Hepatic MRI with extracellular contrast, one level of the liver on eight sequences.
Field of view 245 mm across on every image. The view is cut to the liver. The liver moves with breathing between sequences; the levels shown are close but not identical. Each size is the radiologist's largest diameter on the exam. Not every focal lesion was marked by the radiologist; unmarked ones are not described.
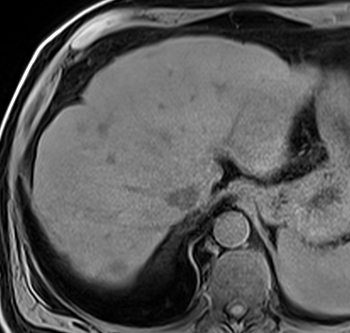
1. Pre-contrast T1 with fat suppression. A 15 mm segment VII lesion has low signal on pre-contrast T1.
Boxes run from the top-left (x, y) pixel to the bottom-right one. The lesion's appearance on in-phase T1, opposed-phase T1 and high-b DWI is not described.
Position of the lesion in segment VII: (110, 261) to (127, 275).
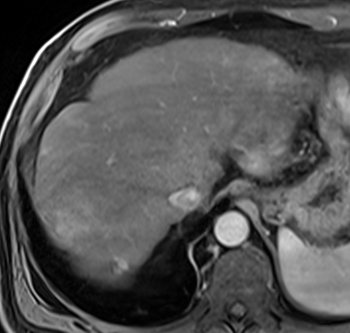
2. Fat-suppressed T1, arterial phase. The lesion in segment VII is brighter than the liver in the arterial phase. Position of the lesion in segment VII: (112, 260) to (127, 275).
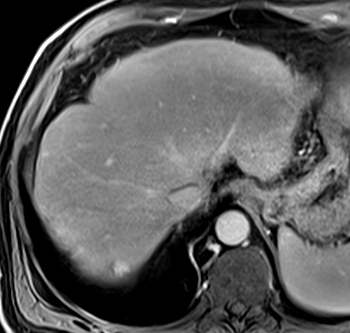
3. Portal venous phase T1 with fat suppression. The lesion in segment VII remains hyperintense to the liver in the portal venous phase without washout and shows no capsule. The lesion in segment VII lies within (111, 259) to (129, 275).
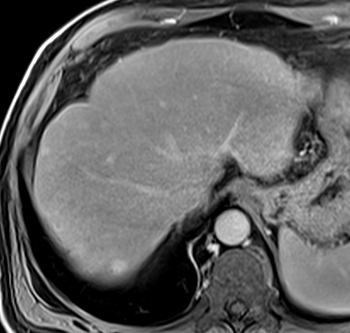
4. T1 fat-sat after contrast, delayed phase. The lesion in segment VII remains hyperintense to the liver in the delayed phase without washout. Bounding box of the lesion in segment VII: (111, 259) to (127, 272).
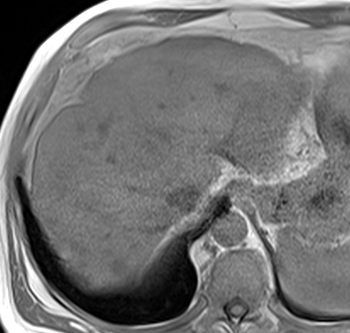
5. In-phase T1.
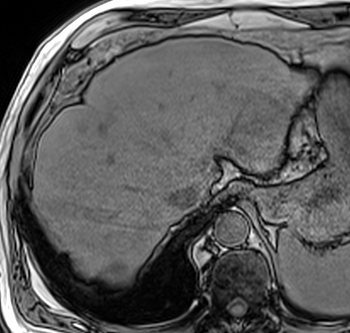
6. Opposed-phase T1.
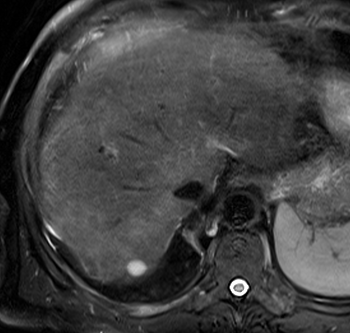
7. Fat-suppressed T2. The lesion in segment VII is markedly hyperintense on T2. Position of the lesion in segment VII: (127, 259) to (146, 275).
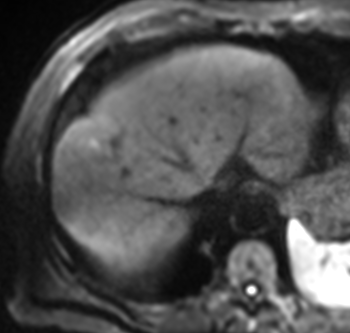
8. Diffusion-weighted, high b-value (b = 600).
- Impression: 15 mm lesion in segment VII. LI-RADS category LR-2 (probably benign). Final label: hemangioma. Another marked finding is a 12 mm segment VIII lesion (LR-2, hemangioma).